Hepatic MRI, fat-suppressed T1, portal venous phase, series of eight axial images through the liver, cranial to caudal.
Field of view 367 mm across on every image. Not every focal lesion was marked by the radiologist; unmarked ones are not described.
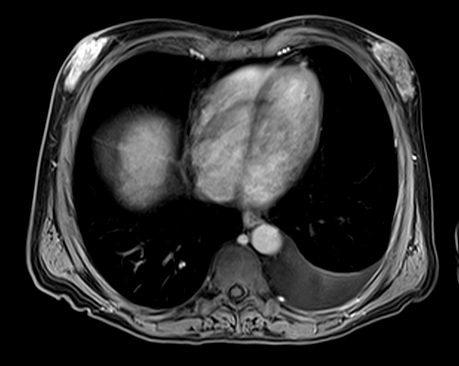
(1/8)
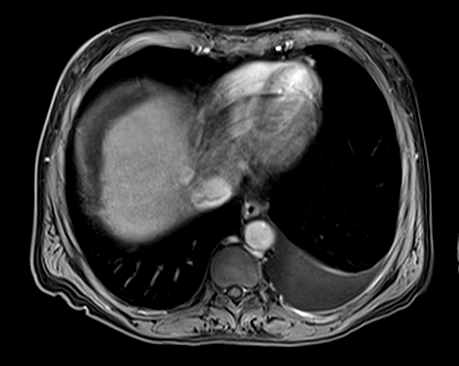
(2/8) An observation of 16 mm in segment 8 is brighter than the liver in the portal venous phase.
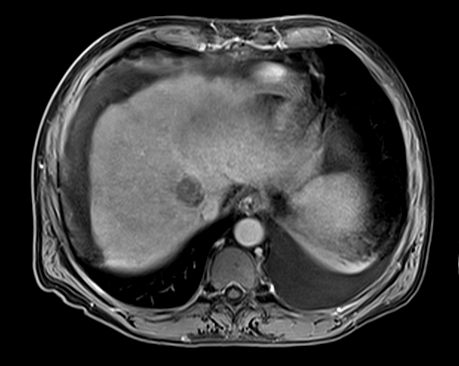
(3/8) A 28 mm observation in segment 8 is darker than the liver in the portal venous phase.
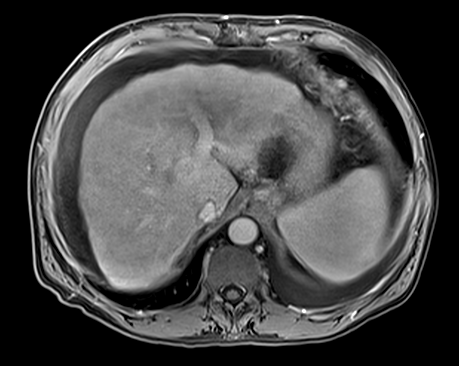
(4/8) A 24 mm observation in segment 8 has nearly the same signal as the liver in the portal venous phase.
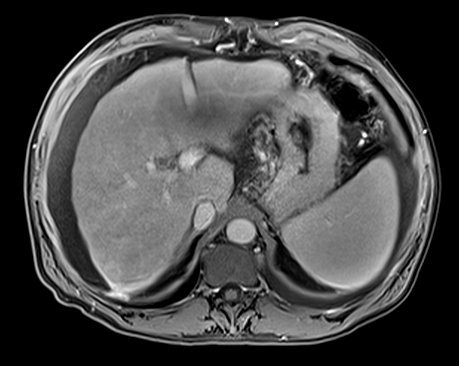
(5/8)
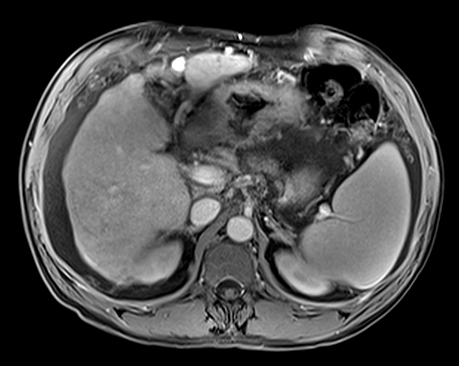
(6/8)
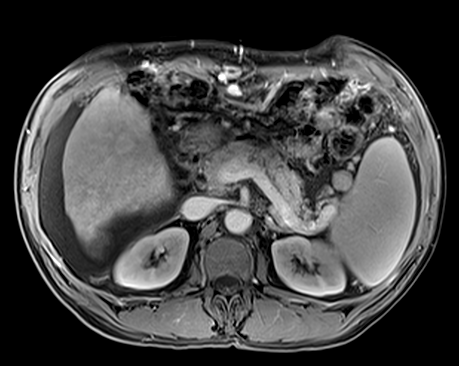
(7/8) An observation of 18 mm in segment 5 has nearly the same signal as the liver in the portal venous phase.
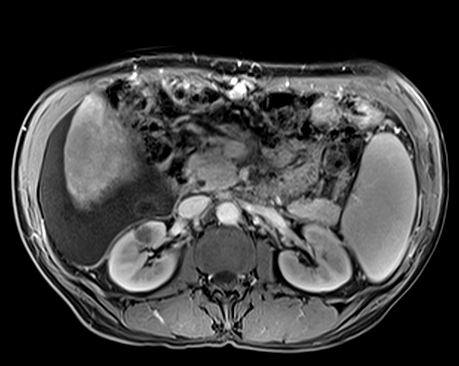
(8/8)
Four lesions marked on this exam: observation of 18 mm in segment 5, LR-5, HCC by imaging; observation of 16 mm in segment 8, LR-5, HCC by imaging; observation of 24 mm in segment 8, LR-5, biopsy-proven HCC; 28 mm observation in segment 8, LR-5, biopsy-proven HCC. Recorded pattern: multiple tumors; Barcelona criteria: beyond early stage. Background: cirrhosis. Background liver as recorded for the exam: moderate cirrhotic distortion, a nodular contour and varices as a sign of portal hypertension.